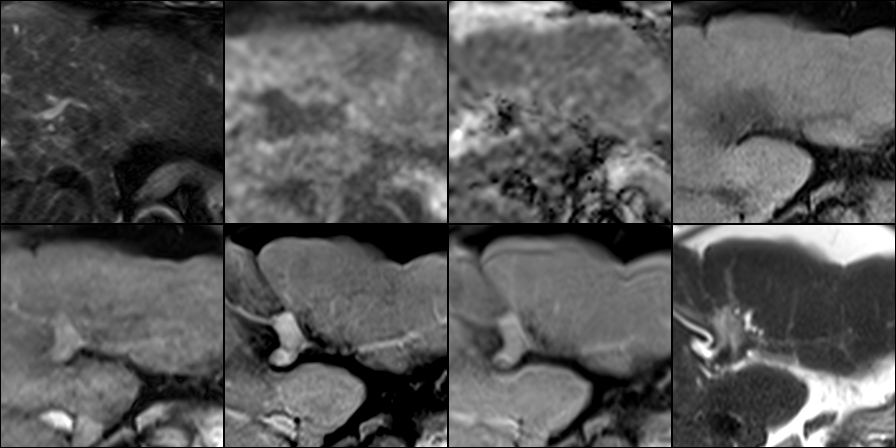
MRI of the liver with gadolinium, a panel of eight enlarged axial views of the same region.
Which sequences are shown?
Top row, left to right: fat-suppressed T2; high-b DWI; ADC map; pre-contrast T1. Bottom row: arterial phase; portal venous phase; delayed phase; T2 HASTE.
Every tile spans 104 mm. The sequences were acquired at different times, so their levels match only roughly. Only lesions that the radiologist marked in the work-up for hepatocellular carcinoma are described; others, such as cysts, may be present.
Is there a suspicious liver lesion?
No HCC was found on this exam. Known cirrhosis.